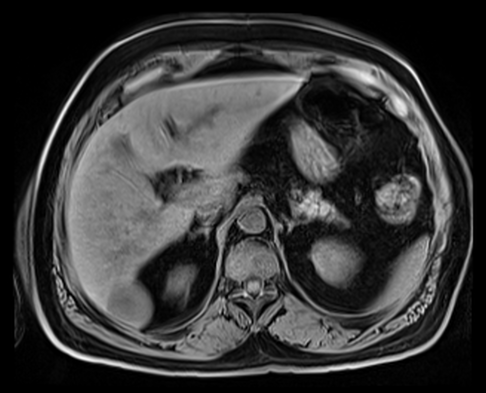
MRI of the liver, axial slice.
Unenhanced T1 fat-sat.
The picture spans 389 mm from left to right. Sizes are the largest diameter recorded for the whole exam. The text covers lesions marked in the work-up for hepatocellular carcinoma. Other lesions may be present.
Description: This image shows a 50 mm observation in segments VI and VII. It is hypointense on pre-contrast T1.
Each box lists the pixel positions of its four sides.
Bounding box of the observation: left=106, top=283, right=150, bottom=327.
Summary: Reading of the full exam: LI-RADS LR-5. HCC by imaging criteria.